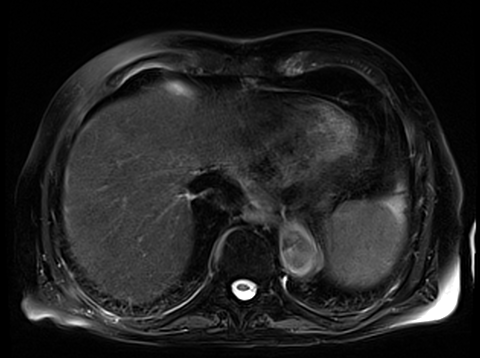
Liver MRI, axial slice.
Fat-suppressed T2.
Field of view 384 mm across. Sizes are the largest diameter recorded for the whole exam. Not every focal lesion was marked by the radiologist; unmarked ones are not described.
- Impression: No hepatocellular carcinoma was diagnosed in this patient. The liver is cirrhotic.